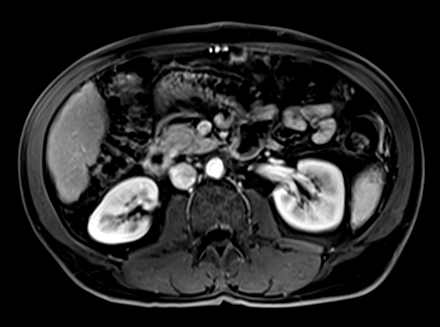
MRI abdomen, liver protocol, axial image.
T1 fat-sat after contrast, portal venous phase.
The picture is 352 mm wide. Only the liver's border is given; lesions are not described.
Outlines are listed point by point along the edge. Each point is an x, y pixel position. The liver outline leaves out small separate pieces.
The outline of the liver runs through (90, 85) (95, 86) (101, 99) (101, 105) (103, 107) (103, 136) (98, 146) (98, 150) (91, 157) (90, 164) (86, 170) (81, 187) (68, 200) (64, 200) (60, 196) (55, 186) (54, 178) (50, 173) (49, 142) (47, 140) (50, 121) (69, 99).